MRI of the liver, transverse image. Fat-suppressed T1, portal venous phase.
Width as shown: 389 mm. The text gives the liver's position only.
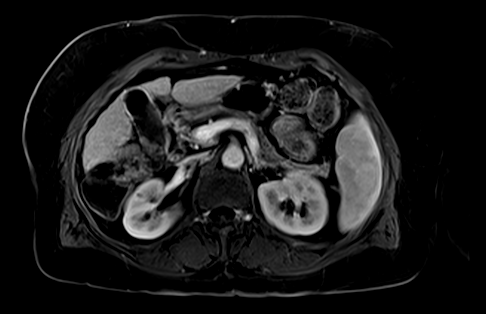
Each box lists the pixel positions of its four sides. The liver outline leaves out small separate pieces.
Bounding box of the liver: left=83, top=97, right=131, bottom=171. A separate part of the liver in this plane: left=173, top=77, right=238, bottom=103. A separate part of the liver in this plane: left=144, top=78, right=169, bottom=96.